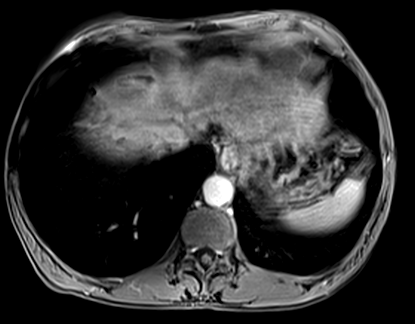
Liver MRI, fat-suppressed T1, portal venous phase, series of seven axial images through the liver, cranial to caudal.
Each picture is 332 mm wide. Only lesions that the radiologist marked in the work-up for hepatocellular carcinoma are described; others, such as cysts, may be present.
(1/7)
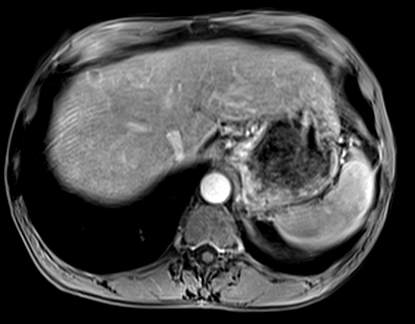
(2/7) A 17 mm segment VIII lesion shows washout in the portal venous phase and is bordered by an enhancing capsule.
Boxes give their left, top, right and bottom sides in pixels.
The lesion in segment VIII lies within left=87, top=71, right=101, bottom=86.
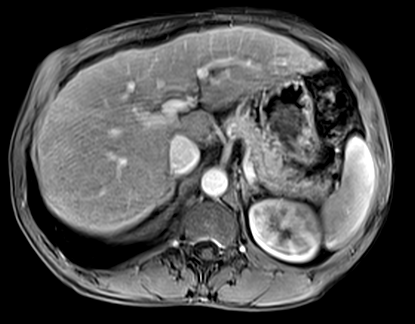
(3/7)
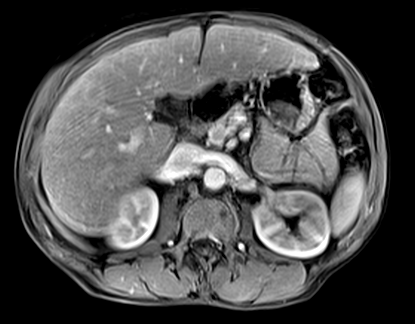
(4/7) A 22 mm segment V lesion has nearly the same signal as the liver in the portal venous phase and has an enhancing capsule. Bounding box of the 22 mm lesion in segment V: left=84, top=84, right=100, bottom=108.
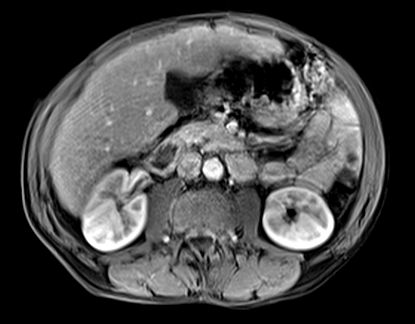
(5/7)
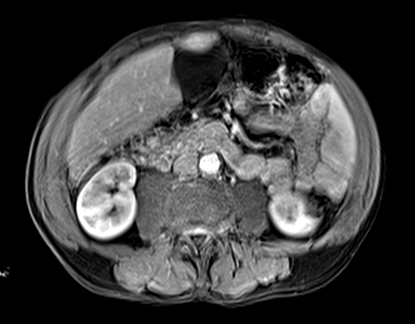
(6/7)
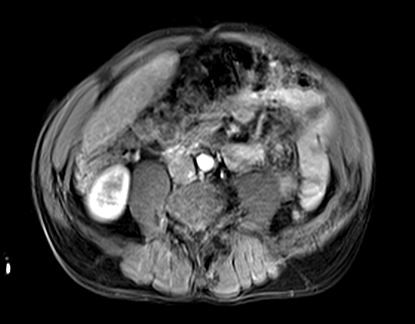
(7/7)
The 11 mm lesion in segment V has no correlate in the portal venous phase. Marked on the whole exam (three): 11 mm lesion in segment V, LR-5, HCC by imaging; 17 mm segment VIII lesion, LR-5, HCC by imaging; 22 mm segment V lesion, LR-5, biopsy-proven HCC. Multiple tumors, early stage by the Barcelona criteria. Background: cirrhosis. Background liver as recorded for the exam: mild cirrhotic distortion.